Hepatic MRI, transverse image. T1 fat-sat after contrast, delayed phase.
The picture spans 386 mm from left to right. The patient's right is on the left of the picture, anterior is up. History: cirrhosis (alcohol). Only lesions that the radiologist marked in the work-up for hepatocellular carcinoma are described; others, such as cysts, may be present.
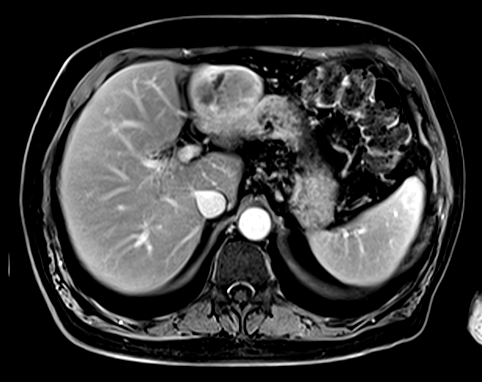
Description: A lesion of 62 mm in segments 2 and 3 is seen. It is darker than the liver in the delayed phase (washout) and has an enhancing capsule.
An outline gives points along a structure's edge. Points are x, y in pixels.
The outline of the lesion runs through 228,68 251,71 267,86 268,98 245,116 224,118 199,107 195,92 199,82 216,69.
IMPRESSION: With all sequences, the radiologist's category is LI-RADS LR-5. Diagnosed as hepatocellular carcinoma on imaging.